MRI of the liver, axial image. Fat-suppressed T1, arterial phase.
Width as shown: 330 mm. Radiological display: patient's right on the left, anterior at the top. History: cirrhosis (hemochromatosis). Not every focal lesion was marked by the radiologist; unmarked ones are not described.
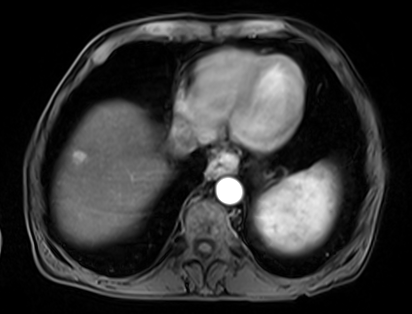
Findings: 12 mm lesion in segment VII. It is hyperenhancing in the arterial phase.
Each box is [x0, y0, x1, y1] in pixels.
The lesion lies within [72, 150, 86, 165].